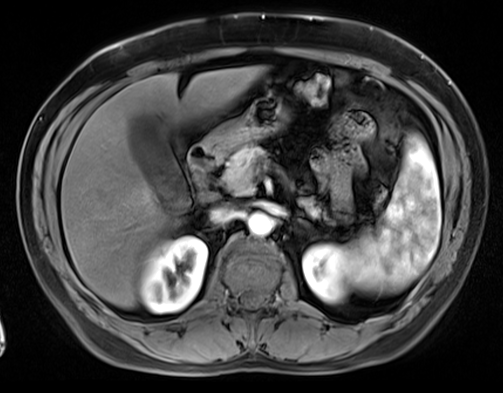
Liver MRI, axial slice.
T1 fat-sat after contrast, arterial phase.
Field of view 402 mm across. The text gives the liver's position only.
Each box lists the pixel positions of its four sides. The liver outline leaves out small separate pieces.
Bounding box of the liver: left=64, top=68, right=264, bottom=306.